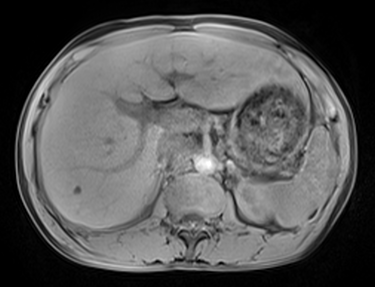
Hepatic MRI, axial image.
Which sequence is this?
Unenhanced T1 fat-sat.
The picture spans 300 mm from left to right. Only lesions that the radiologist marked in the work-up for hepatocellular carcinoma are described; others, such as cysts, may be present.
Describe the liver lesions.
There is a 14 mm segment 5 lesion. It is about isointense to the liver on pre-contrast T1. This slice passes off its center.
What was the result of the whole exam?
Reading of the full exam: LI-RADS category LR-5 (definitely HCC). Diagnosed as hepatocellular carcinoma on imaging.